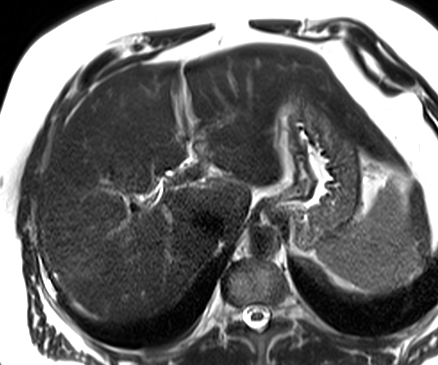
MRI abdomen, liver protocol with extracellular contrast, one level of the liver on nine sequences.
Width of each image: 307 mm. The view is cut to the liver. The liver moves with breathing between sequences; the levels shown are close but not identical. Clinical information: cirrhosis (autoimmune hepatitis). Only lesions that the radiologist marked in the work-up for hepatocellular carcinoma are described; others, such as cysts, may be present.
1. T2 HASTE.
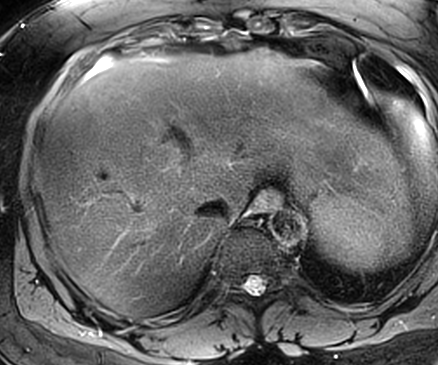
2. T2 fat-sat.
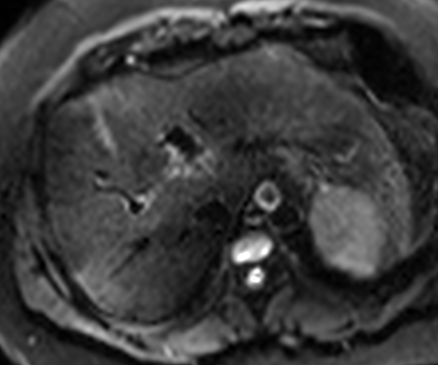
3. Diffusion-weighted, low b-value (b = 40).
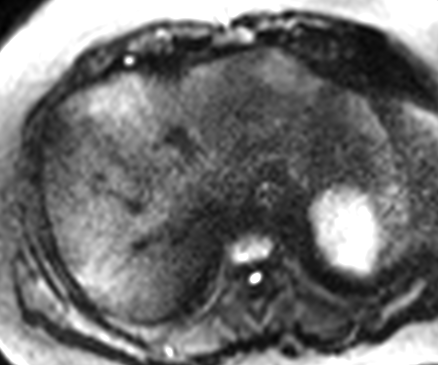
4. DWI at high b-value (b = 800).
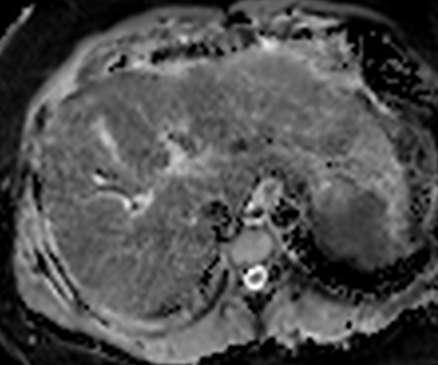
5. ADC map.
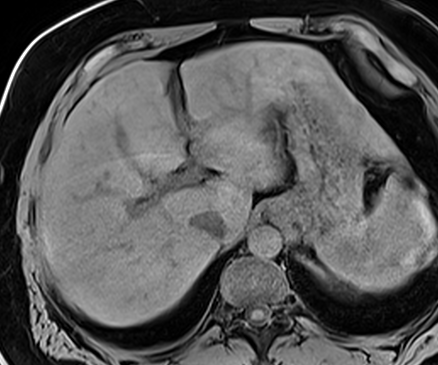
6. Fat-suppressed T1 before contrast.
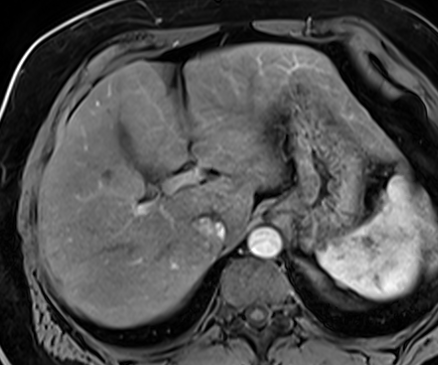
7. T1 fat-sat after contrast, arterial phase.
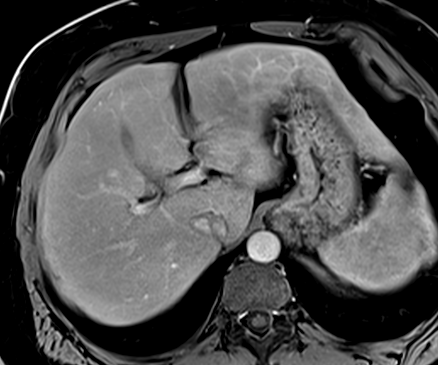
8. Portal venous phase T1 with fat suppression.
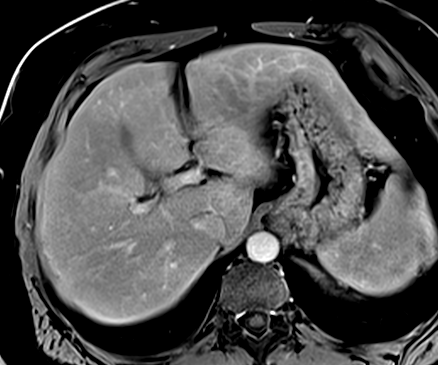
9. T1 fat-sat after contrast, delayed phase.
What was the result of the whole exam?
No HCC was found on this exam.